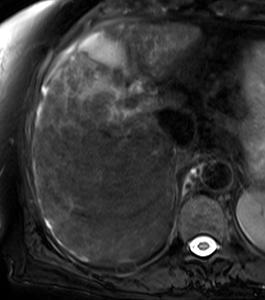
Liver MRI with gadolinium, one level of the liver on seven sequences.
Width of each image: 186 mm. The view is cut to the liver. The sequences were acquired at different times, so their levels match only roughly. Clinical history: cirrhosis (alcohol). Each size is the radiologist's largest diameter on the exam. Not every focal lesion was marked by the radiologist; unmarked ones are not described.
(1/7) T2 with fat suppression.
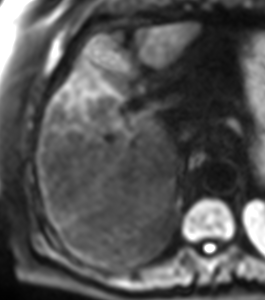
(2/7) DWI at high b-value (b = 600).
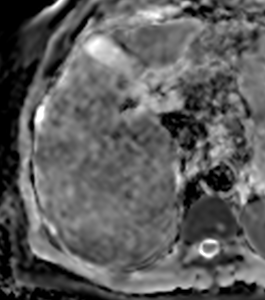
(3/7) Apparent diffusion coefficient map.
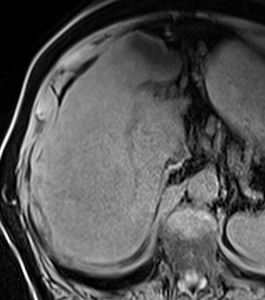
(4/7) Pre-contrast T1 with fat suppression.
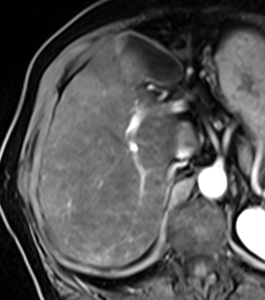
(5/7) Fat-suppressed T1, arterial phase.
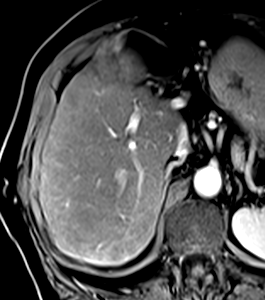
(6/7) T1 fat-sat after contrast, portal venous phase.
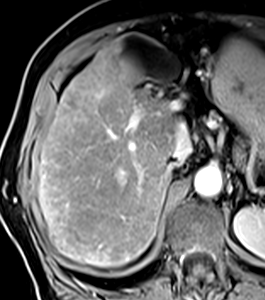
(7/7) Fat-suppressed T1, delayed phase.
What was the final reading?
This patient had no HCC.